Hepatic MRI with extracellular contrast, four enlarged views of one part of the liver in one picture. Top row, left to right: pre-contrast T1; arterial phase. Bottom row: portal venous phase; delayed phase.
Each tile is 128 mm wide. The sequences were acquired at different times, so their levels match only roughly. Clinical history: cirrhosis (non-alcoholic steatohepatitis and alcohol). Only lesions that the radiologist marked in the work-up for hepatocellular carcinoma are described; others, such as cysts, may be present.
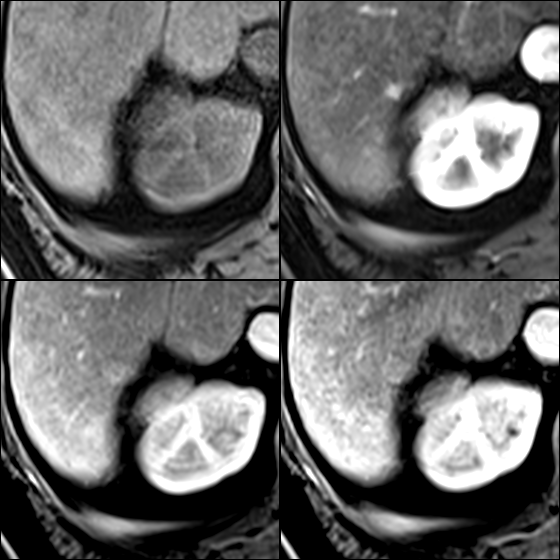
A 12 mm lesion in segment VI is seen. It enhances more than the liver in the arterial phase. It has nearly the same signal as the liver in the portal venous phase and has no enhancing capsule. It is about isointense to the liver in the delayed phase. It cannot be told from the liver on pre-contrast T1. Washout was recorded for this lesion and is subtle at most on these views. Major features: arterial phase hyperenhancement and washout. LR-5 (definitely HCC). HCC by imaging criteria.